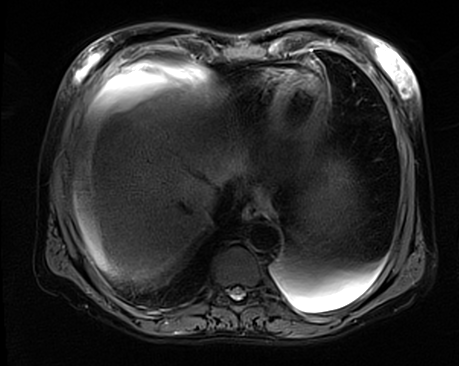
MRI of the liver, transverse image.
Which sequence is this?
T2 fat-sat.
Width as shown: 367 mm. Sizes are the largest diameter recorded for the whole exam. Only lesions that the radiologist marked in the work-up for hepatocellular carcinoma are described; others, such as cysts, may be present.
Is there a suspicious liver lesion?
There is a nodule of 28 mm in segment 8. It is mildly hyperintense on T2.
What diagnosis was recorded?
With all sequences, the radiologist's category is LI-RADS category LR-5 (definitely HCC). Biopsy showed hepatocellular carcinoma.